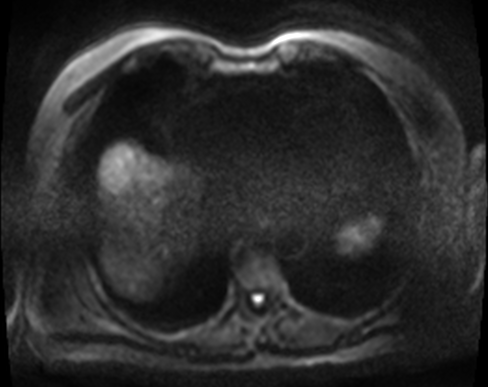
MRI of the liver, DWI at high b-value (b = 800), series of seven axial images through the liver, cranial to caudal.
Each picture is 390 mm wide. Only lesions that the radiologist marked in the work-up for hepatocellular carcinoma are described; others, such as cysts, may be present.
Image 1
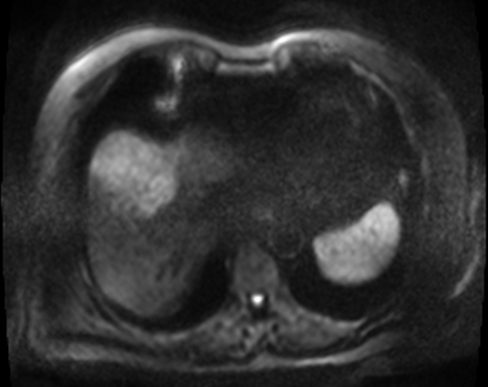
Image 2: A 7.0 cm segment VIII mass has high signal on high b-value diffusion.
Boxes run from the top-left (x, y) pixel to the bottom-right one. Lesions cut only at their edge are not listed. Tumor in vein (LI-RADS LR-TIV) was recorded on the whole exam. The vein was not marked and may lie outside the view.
The mass lies within (92, 132) to (175, 217).
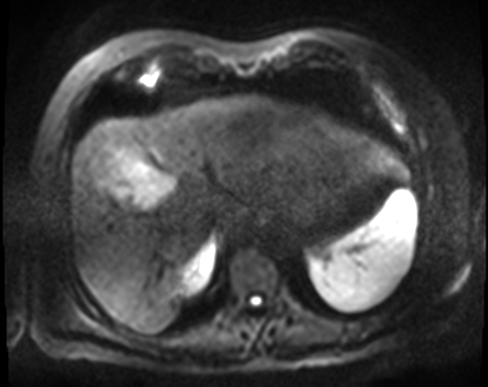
Image 3: The mass is seen again. The mass lies within (111, 162) to (173, 208).
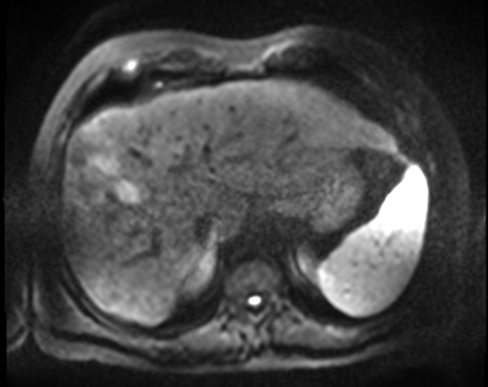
Image 4
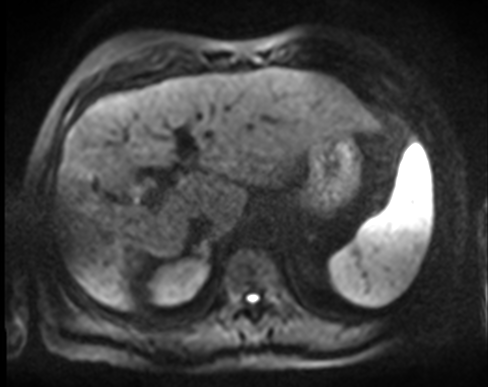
Image 5
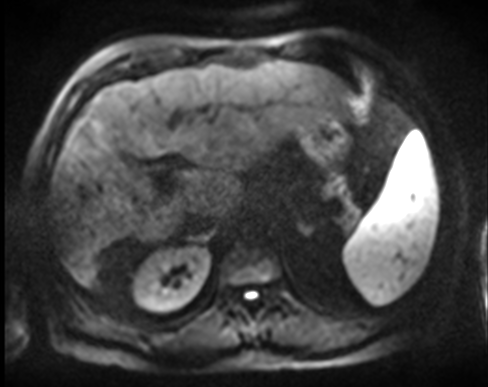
Image 6
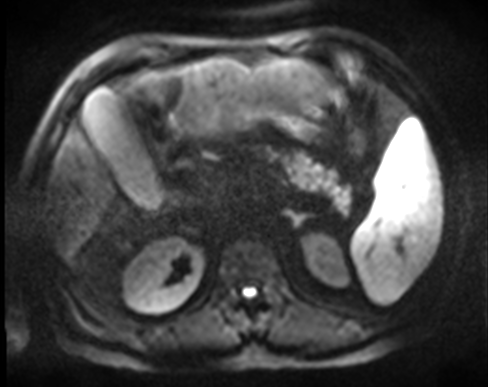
Image 7
Impression: One lesion marked on this exam: 7.0 cm segment VIII mass, recorded as HCC. Infiltrative tumor, beyond early stage by the Barcelona criteria. The liver is cirrhotic. Background liver as recorded for the exam: moderate cirrhotic distortion.